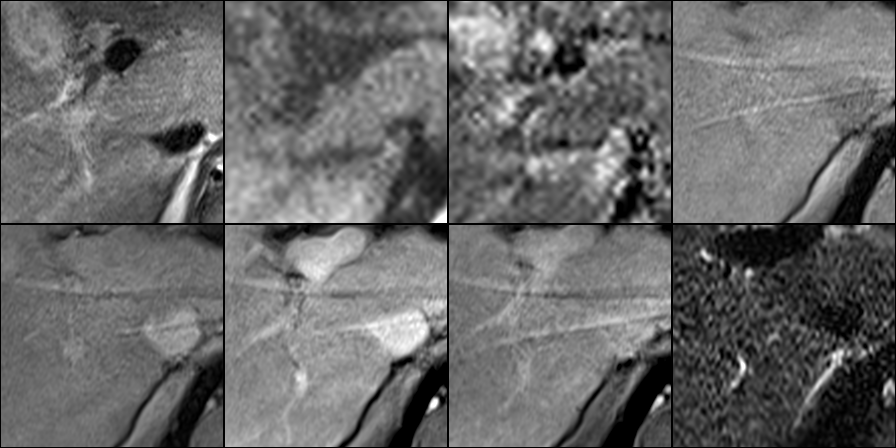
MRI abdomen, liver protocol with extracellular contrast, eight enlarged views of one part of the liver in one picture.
Top row, left to right: fat-suppressed T2; high-b DWI; ADC map; pre-contrast T1. Bottom row: arterial phase; portal venous phase; delayed phase; T2 HASTE.
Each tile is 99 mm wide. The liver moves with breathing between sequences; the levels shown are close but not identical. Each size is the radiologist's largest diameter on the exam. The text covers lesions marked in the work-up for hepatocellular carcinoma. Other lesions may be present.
- Findings: This image shows an 11 mm segment 6 lesion. It has nearly the same signal as the liver on pre-contrast T1. It enhances more than the liver in the arterial phase. It has no correlate on high b-value diffusion, on the ADC map, in the portal venous phase or in the delayed phase. There is no restricted diffusion.
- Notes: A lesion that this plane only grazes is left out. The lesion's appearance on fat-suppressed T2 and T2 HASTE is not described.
- Impression: 11 mm segment 6 lesion. LR-3, intermediate probability of malignancy. Recorded as a presumed dysplastic nodule; not diagnosed as HCC.